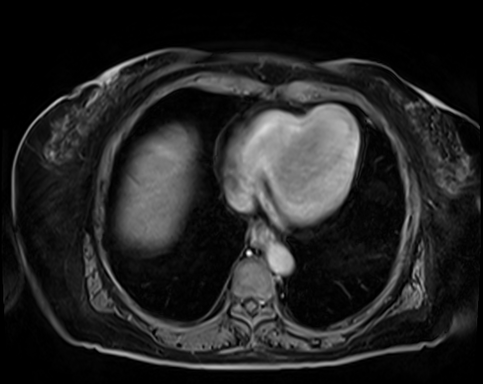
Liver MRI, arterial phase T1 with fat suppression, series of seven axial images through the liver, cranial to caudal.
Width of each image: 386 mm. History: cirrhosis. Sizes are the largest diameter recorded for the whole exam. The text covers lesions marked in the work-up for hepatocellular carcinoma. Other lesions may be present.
1.
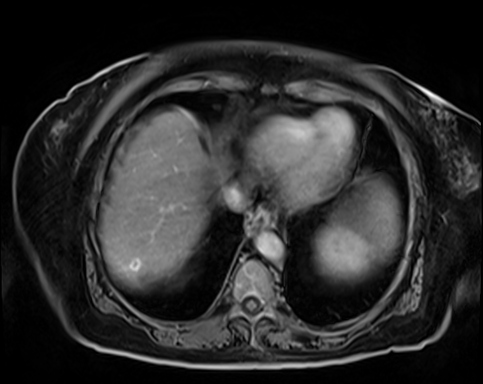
2. A 12 mm segment 7 observation enhances more than the liver in the arterial phase.
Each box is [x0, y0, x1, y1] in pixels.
The observation in segment 7 lies within [130, 258, 139, 271].
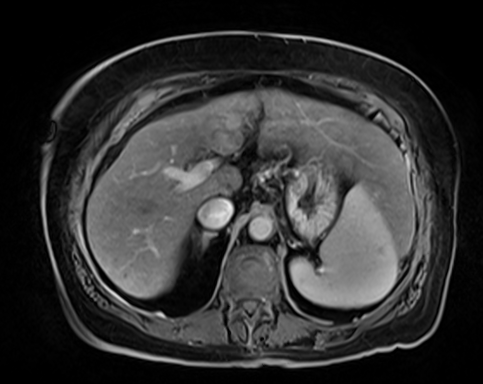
3. An observation of 44 mm in segment 4 is hyperenhancing in the arterial phase. Bounding box of the observation in segment 4: [204, 110, 254, 154].
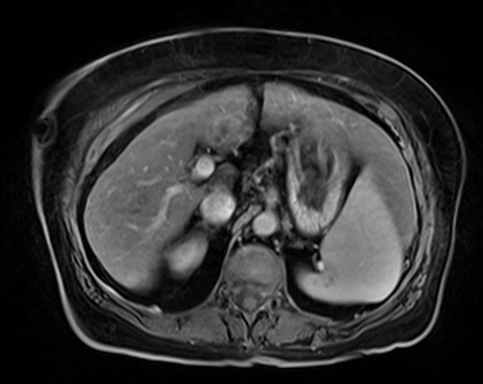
4. The observation in segment 4 is seen again. The observation in segment 4 lies within [206, 112, 252, 154].
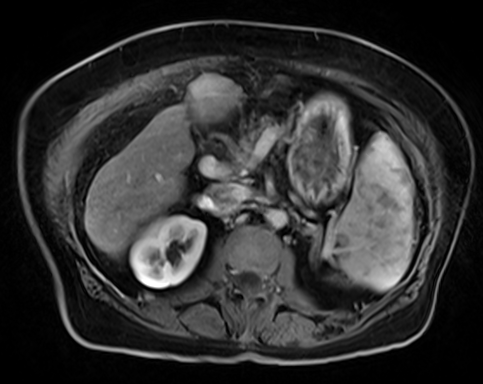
5.
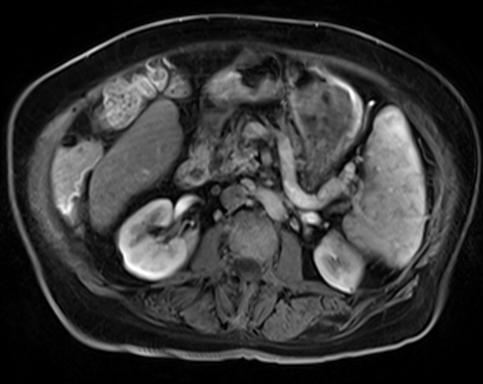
6.
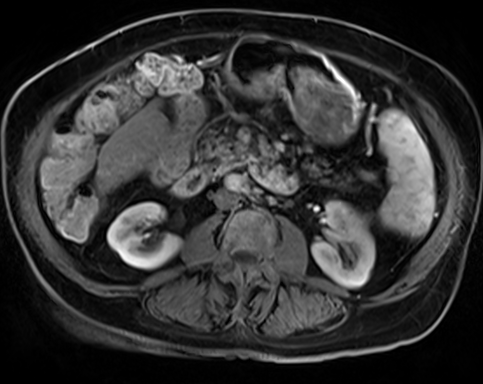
7.
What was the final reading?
Two lesions marked on this exam: observation of 44 mm in segment 4, LR-5, HCC by imaging; 12 mm observation in segment 7, LR-4, presumed dysplastic nodule. Recorded pattern: single tumor; Barcelona criteria: early stage. Background liver as recorded for the exam: moderate cirrhotic distortion and varices as a sign of portal hypertension.